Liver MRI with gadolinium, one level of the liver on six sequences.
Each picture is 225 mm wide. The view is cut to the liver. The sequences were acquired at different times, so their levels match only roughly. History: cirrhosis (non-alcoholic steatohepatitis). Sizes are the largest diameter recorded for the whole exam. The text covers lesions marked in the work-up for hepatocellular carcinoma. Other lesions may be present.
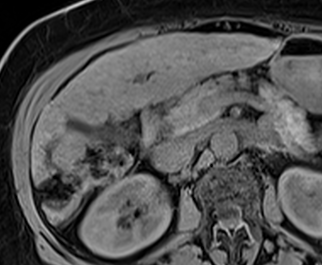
1. Pre-contrast T1 with fat suppression. A 30 mm segment V observation is about isointense to the liver on pre-contrast T1.
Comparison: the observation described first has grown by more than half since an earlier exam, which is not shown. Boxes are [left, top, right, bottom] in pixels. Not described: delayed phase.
Position of the observation: [53, 135, 83, 170].
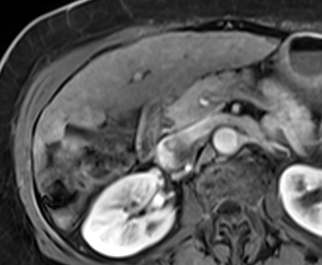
2. T1 fat-sat after contrast, arterial phase. The observation is darker than the liver in the arterial phase. The observation lies within [54, 140, 81, 164].
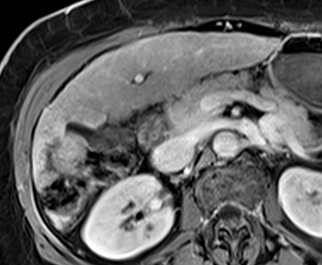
3. Portal venous phase T1 with fat suppression. The observation is about isointense to the liver in the portal venous phase. The observation lies within [53, 137, 84, 172].
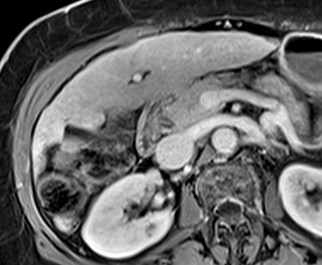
4. Fat-suppressed T1, delayed phase.
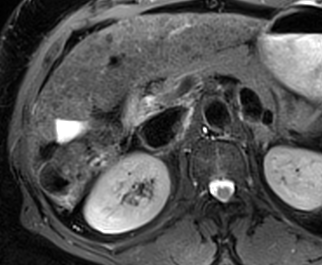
5. Fat-suppressed T2. The observation is visible on T2. Position of the observation: [55, 144, 84, 174].
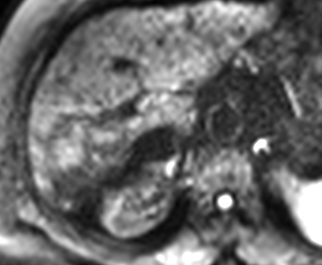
6. Diffusion-weighted, high b-value (b = 800 s/mm²). The observation has high signal on high b-value diffusion. Position of the observation: [55, 143, 84, 172].
Description: Arterial phase hyperenhancement was recorded for this lesion but is not obvious on these images.
Impression: 30 mm segment V observation. LR-5, definitely HCC. Biopsy showed well differentiated hepatocellular carcinoma.